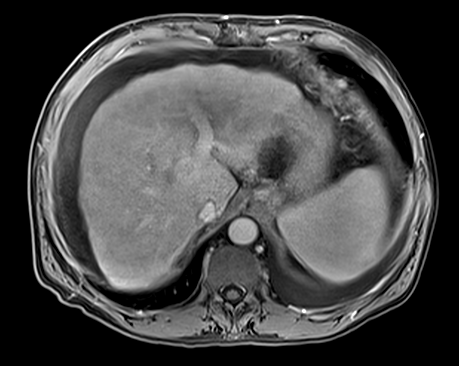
Liver MRI, transverse image.
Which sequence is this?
Portal venous phase T1 with fat suppression.
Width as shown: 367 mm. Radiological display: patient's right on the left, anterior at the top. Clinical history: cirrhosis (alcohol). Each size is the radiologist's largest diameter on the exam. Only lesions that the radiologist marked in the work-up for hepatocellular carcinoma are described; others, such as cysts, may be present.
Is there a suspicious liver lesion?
This image shows a lesion of 24 mm in segment 8. It is about isointense to the liver in the portal venous phase. The radiologist also recorded an enhancing capsule in the portal venous phase. Washout in the portal venous phase was recorded for this lesion and is subtle at most on this image.
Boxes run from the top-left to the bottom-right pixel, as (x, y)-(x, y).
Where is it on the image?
Position of the lesion: (176, 160)-(199, 183). A second reader placed it within (176, 159)-(199, 183).
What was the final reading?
With all sequences, the radiologist's category is LR-5, definitely HCC. Biopsy: hepatocellular carcinoma.